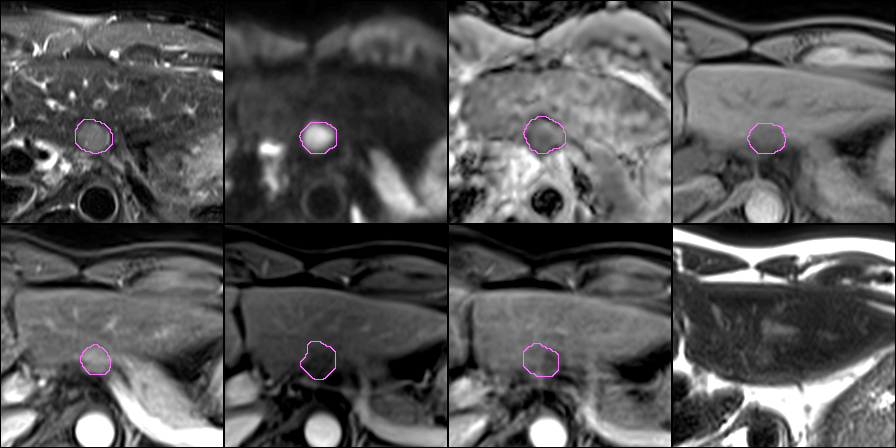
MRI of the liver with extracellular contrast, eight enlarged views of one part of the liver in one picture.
Tiles from left to right. Upper row: fat-suppressed T2; high-b DWI; ADC map; pre-contrast T1. Lower row: arterial phase; portal venous phase; delayed phase; T2 HASTE.
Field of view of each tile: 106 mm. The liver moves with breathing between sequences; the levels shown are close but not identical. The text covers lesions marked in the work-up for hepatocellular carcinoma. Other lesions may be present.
This image shows a 1.8 cm segment III lesion. It is hyperintense on T2. It is markedly hyperintense on high b-value diffusion. It is visible on the ADC map. It has low signal on pre-contrast T1. It shows arterial phase hyperenhancement. It washes out in the portal venous phase. It is darker than the liver in the delayed phase (washout). The radiologist also recorded an enhancing capsule.
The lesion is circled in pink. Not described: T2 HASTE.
Major features: arterial phase hyperenhancement, washout and an enhancing capsule. LR-5, definitely HCC. Tissue diagnosis: moderately differentiated HCC.